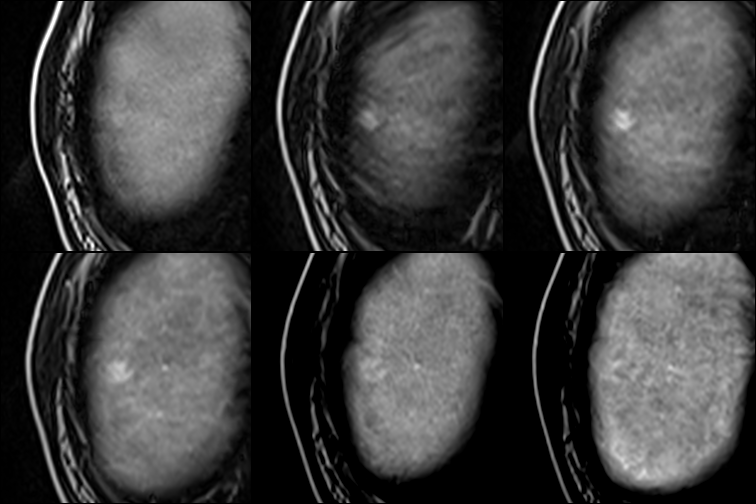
Hepatic MRI with extracellular contrast, six enlarged views of one part of the liver in one picture.
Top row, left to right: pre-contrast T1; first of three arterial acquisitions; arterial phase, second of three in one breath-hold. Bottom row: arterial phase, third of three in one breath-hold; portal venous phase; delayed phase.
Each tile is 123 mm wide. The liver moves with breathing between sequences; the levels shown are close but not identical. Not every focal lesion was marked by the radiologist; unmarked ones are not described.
This image shows a 14 mm segment VII observation. It is hyperenhancing in the arterial phase. It has nearly the same signal as the liver in the portal venous phase and has an enhancing capsule. It is partly darker than the liver in the delayed phase (subtle washout).
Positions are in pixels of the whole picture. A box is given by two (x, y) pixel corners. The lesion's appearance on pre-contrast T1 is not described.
Position of the observation on the delayed phase tile: (614, 364)-(633, 380). Major LI-RADS features recorded: arterial phase hyperenhancement, washout and an enhancing capsule. LR-5 (definitely HCC). Diagnosed as hepatocellular carcinoma on imaging.